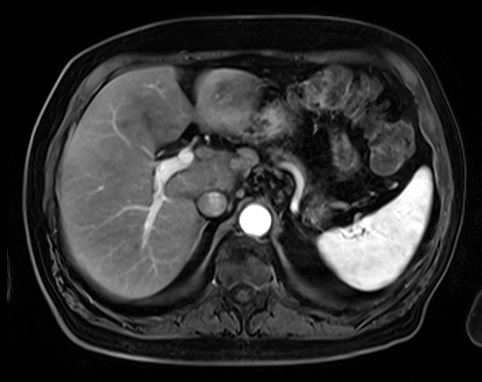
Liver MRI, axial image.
Fat-suppressed T1, arterial phase.
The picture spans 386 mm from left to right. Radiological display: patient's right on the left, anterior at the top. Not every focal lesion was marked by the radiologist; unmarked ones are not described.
Reading: Lesion of 62 mm in segments 2 and 3. It is darker than the liver in the arterial phase. It is cut away from its widest part here. Arterial phase hyperenhancement was recorded for this lesion but is not obvious on this image.
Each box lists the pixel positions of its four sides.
Position of the lesion: left=199, top=78, right=257, bottom=109.
Conclusion: With all sequences, the radiologist's category is LR-5, definitely HCC. HCC by imaging criteria.